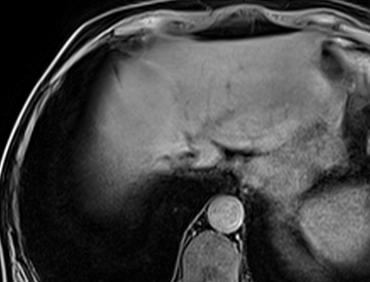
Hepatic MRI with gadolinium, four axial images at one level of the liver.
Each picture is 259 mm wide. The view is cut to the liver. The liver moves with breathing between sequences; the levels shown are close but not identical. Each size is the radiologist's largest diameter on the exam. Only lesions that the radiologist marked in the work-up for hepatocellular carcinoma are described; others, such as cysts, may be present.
Image 1: Pre-contrast T1 with fat suppression.
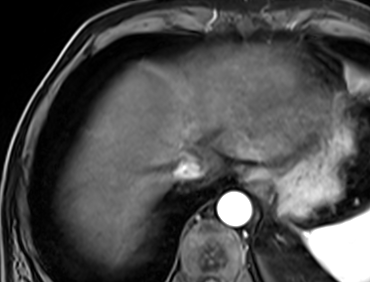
Image 2: T1 fat-sat after contrast, arterial phase.
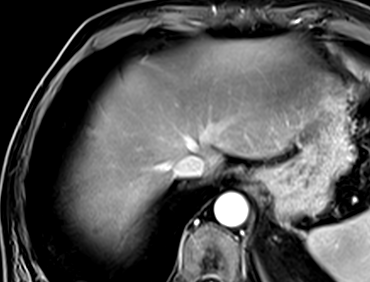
Image 3: Fat-suppressed T1, portal venous phase.
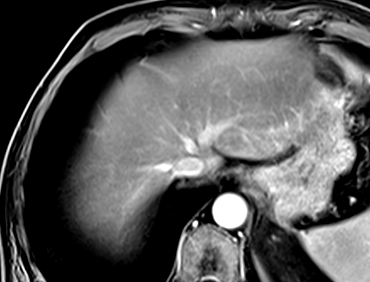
Image 4: T1 fat-sat after contrast, delayed phase.
IMPRESSION: No HCC was found on this exam. No cirrhosis was recorded.